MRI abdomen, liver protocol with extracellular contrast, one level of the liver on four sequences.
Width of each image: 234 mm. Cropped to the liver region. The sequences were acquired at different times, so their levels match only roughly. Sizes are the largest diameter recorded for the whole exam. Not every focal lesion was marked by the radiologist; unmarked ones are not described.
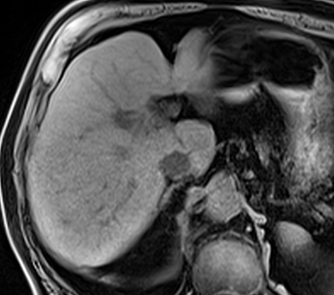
(1/4) Pre-contrast T1 with fat suppression.
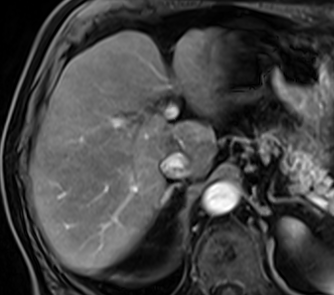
(2/4) T1 fat-sat after contrast, arterial phase.
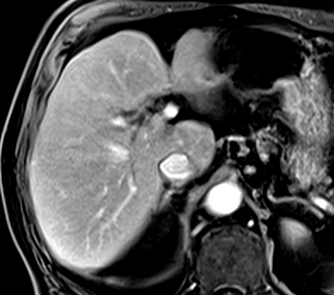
(3/4) Fat-suppressed T1, portal venous phase.
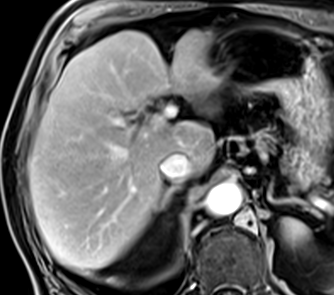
(4/4) Delayed phase T1 with fat suppression.
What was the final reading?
No HCC was found on this exam. Known cirrhosis.